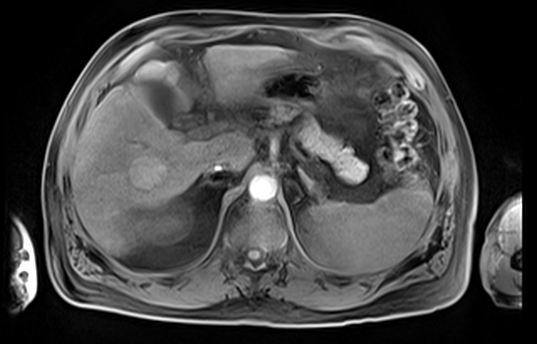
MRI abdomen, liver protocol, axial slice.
Pre-contrast T1 with fat suppression.
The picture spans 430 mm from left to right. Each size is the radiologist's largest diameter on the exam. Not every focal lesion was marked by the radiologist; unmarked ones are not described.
- Findings: This image shows a 34 mm segment V lesion. It has high signal on pre-contrast T1.